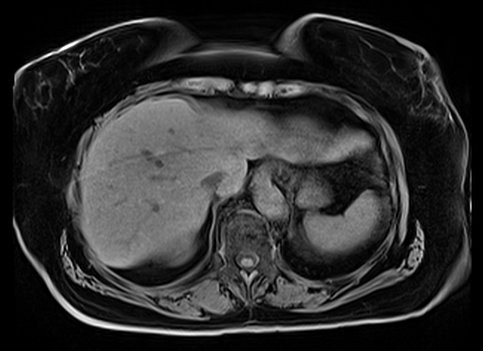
MRI abdomen, liver protocol, axial image.
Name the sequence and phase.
Unenhanced T1 fat-sat.
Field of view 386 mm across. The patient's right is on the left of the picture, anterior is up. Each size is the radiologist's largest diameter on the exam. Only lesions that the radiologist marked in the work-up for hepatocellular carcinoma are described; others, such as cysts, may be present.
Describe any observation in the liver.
No hepatocellular carcinoma was diagnosed in this patient. No cirrhosis was recorded.